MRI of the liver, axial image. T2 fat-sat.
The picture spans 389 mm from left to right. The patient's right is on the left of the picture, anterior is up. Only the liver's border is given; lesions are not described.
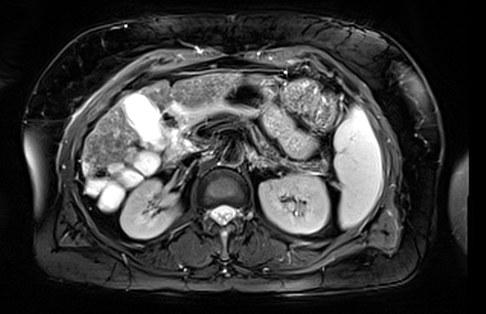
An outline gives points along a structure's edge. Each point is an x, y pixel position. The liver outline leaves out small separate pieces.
Liver outline: 217,74 238,74 239,78 220,96 203,104 189,104 178,99 170,98 165,107 160,111 160,106 152,99 152,96 143,90 160,82 165,82 169,88 174,88 178,82 195,79 201,76 215,76. Another part of it: 117,107 119,107 119,111 125,123 136,136 136,139 130,144 120,148 112,159 102,163 87,174 85,172 85,149 87,147 88,140 100,122.